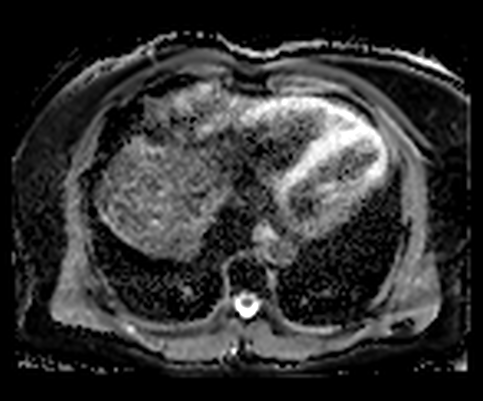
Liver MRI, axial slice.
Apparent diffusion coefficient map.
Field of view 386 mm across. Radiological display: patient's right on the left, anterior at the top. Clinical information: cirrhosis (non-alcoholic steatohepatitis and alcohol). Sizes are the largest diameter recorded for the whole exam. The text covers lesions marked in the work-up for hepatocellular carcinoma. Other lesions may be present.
No HCC was found on this exam.